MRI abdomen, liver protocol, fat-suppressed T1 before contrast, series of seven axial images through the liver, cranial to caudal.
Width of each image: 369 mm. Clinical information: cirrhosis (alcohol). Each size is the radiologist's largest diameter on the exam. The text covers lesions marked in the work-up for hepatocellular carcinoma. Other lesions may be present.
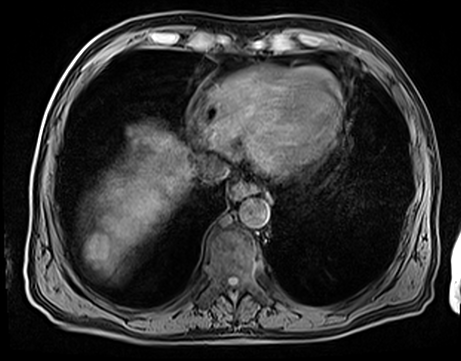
Image 1 of 7
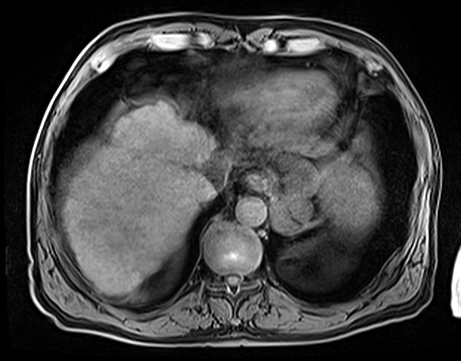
Image 2 of 7
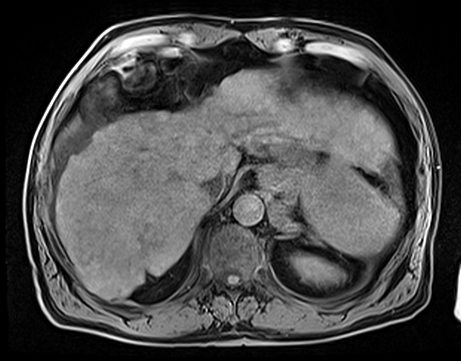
Image 3 of 7
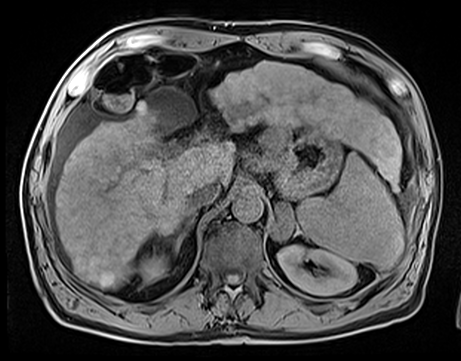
Image 4 of 7: A 16 mm lesion in segment 7 has high signal on pre-contrast T1.
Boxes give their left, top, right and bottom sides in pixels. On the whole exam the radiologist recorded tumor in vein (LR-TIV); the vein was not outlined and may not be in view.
Bounding box of the lesion in segment 7: left=99, top=271, right=113, bottom=288.
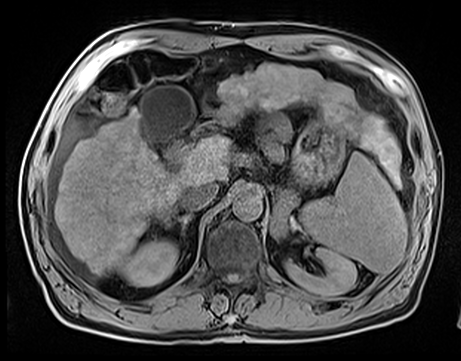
Image 5 of 7
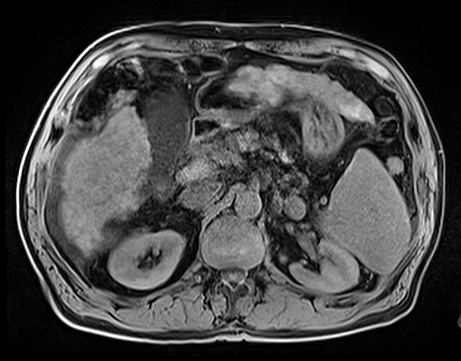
Image 6 of 7
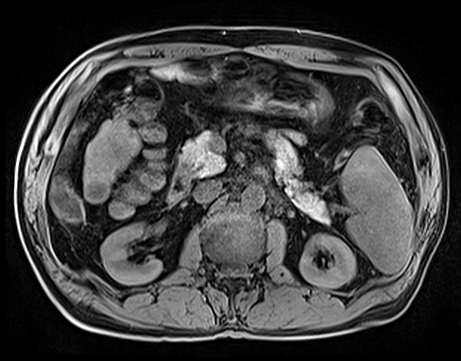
Image 7 of 7: A 23 mm segment 6 lesion is hypointense on pre-contrast T1. Bounding box of the lesion in segment 6: left=86, top=179, right=110, bottom=202.
Impression: Two lesions marked on this exam: 23 mm lesion in segment 6, recorded as HCC; 16 mm lesion in segment 7, LR-3, presumed dysplastic nodule. Single tumor, early stage by the Barcelona criteria. Background liver as recorded for the exam: extensive cirrhotic distortion and varices as a sign of portal hypertension.